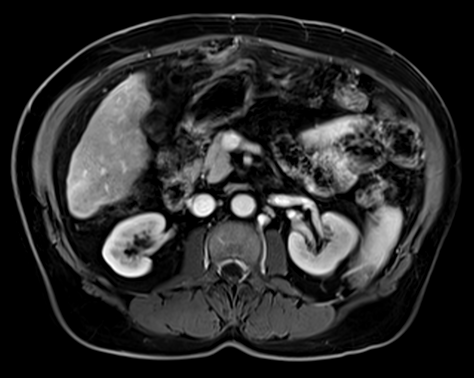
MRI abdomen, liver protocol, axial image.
Fat-suppressed T1, portal venous phase.
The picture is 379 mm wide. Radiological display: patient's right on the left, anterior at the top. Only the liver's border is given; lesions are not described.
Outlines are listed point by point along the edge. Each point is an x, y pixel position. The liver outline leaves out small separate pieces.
Liver outline: 139,75 141,76 140,85 145,96 145,104 137,118 135,128 137,130 138,137 147,150 144,162 122,193 113,199 99,201 85,215 78,215 72,209 71,205 71,173 75,153 80,148 93,120 103,109 109,98 126,83.